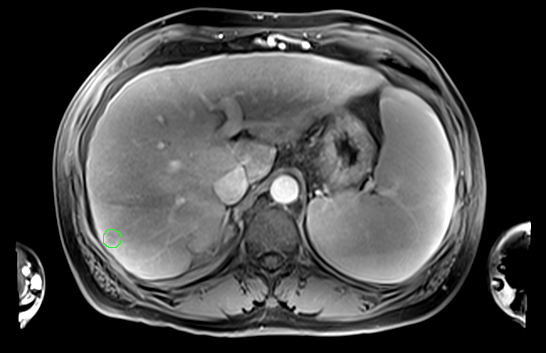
Hepatic MRI, transverse image.
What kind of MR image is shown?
Portal venous phase T1 with fat suppression.
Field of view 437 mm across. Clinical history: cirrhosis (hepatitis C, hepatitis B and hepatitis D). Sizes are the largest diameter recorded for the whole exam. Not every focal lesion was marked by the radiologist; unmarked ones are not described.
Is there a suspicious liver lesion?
1.3 cm segment 7 nodule. It is about isointense to the liver in the portal venous phase and has an enhancing capsule. Washout in the portal venous phase was recorded for this lesion and is subtle at most on this image.
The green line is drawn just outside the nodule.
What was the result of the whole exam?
Reading of the full exam: LR-5 (definitely HCC). Diagnosed as hepatocellular carcinoma on imaging.